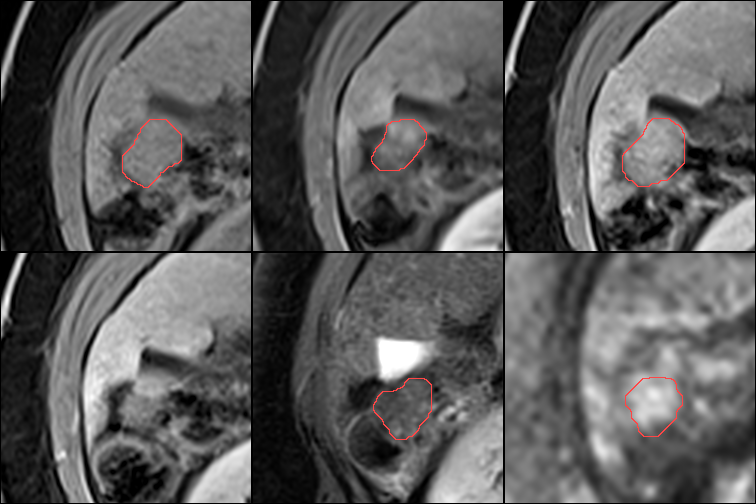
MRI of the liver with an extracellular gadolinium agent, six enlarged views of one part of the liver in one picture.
Tiles from left to right. Upper row: pre-contrast T1; arterial phase; portal venous phase. Lower row: delayed phase; fat-suppressed T2; high-b DWI.
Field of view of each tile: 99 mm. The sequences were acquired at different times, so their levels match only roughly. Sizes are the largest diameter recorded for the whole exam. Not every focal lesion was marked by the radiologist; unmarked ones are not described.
There is a 30 mm lesion in segment V. It has nearly the same signal as the liver on pre-contrast T1. It is darker than the liver in the arterial phase. It has nearly the same signal as the liver in the portal venous phase. It can be seen on T2. It has high signal on high b-value diffusion. Arterial phase hyperenhancement was recorded for this lesion but is not obvious on these views.
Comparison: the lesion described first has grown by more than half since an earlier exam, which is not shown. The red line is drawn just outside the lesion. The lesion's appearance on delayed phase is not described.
LI-RADS category LR-5 (definitely HCC). Tissue diagnosis: well differentiated HCC.